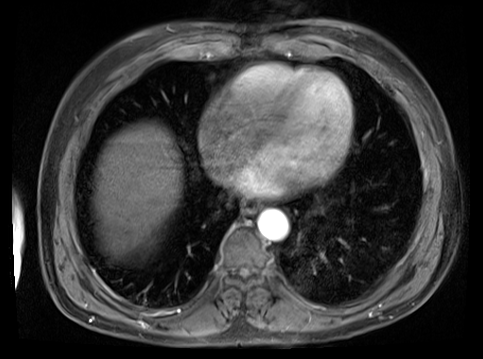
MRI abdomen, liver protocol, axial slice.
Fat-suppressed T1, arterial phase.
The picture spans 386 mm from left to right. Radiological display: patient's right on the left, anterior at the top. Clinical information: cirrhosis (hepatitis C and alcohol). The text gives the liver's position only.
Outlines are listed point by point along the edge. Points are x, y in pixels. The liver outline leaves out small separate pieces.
The outline of the liver runs through 142,123 154,123 159,125 167,134 175,158 177,190 167,219 153,243 141,256 127,257 112,253 102,239 98,210 99,174 106,149 119,136 135,125.